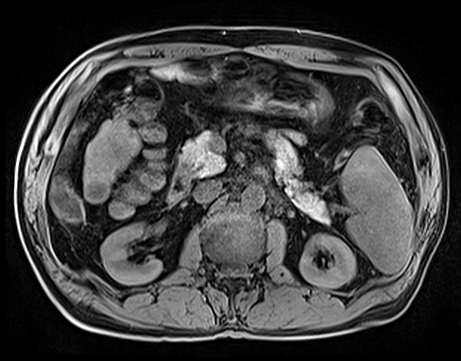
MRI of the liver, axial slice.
Unenhanced T1 fat-sat.
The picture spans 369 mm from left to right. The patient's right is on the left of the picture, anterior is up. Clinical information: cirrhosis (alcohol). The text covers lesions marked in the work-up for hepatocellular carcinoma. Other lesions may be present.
Reading: A 2.3 cm segment 6 nodule is seen. It is darker than the liver on pre-contrast T1.
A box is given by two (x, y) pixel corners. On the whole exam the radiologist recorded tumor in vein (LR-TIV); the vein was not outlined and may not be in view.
The nodule lies within (86, 179)-(110, 202).